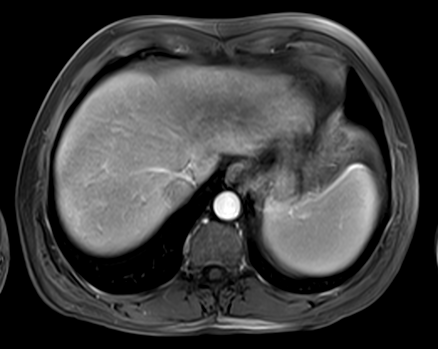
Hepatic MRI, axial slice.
Portal venous phase T1 with fat suppression.
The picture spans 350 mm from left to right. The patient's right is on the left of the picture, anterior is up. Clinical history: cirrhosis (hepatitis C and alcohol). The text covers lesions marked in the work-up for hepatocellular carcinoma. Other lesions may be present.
A 32 mm lesion in segment VII is seen. It washes out in the portal venous phase. An enhancing capsule in the portal venous phase was recorded for this lesion.
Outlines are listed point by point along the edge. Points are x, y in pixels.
Outline of the lesion: (173, 175) (187, 175) (190, 180) (195, 183) (195, 192) (179, 205) (170, 204) (163, 195) (163, 185) (166, 180). On the whole exam it was read as LR-5, definitely HCC. Biopsy: moderately differentiated hepatocellular carcinoma.